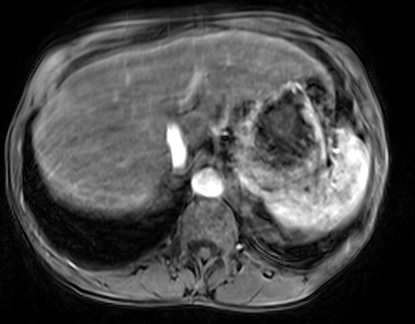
MRI abdomen, liver protocol, axial slice.
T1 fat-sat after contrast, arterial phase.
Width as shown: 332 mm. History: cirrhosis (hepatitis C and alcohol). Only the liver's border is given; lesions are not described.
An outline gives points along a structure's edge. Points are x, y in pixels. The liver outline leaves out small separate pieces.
The outline of the liver runs through (224, 36) (242, 36) (261, 44) (283, 46) (296, 55) (314, 63) (316, 67) (281, 77) (270, 87) (255, 91) (241, 90) (231, 95) (225, 103) (220, 104) (213, 109) (211, 126) (205, 135) (195, 142) (188, 144) (180, 122) (176, 119) (169, 120) (163, 129) (163, 142) (167, 154) (168, 166) (162, 170) (150, 191) (140, 198) (120, 203) (87, 203) (68, 199) (51, 174) (47, 163) (45, 145) (43, 141) (43, 123) (61, 103) (66, 85) (76, 78) (99, 69) (112, 66) (129, 58) (158, 55) (181, 48) (190, 43) (209, 42).